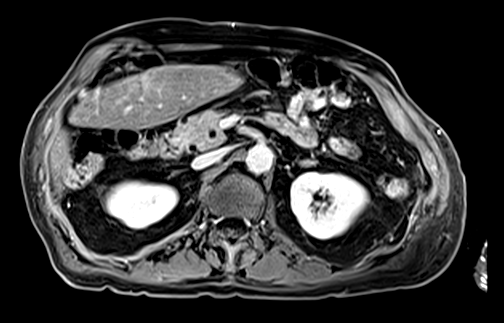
MRI of the liver, transverse image.
T1 fat-sat after contrast, delayed phase.
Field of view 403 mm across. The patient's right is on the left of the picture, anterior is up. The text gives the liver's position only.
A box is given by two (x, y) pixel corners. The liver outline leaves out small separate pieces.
The liver lies within (68, 66)-(241, 129). Another part of it: (49, 130)-(65, 175).